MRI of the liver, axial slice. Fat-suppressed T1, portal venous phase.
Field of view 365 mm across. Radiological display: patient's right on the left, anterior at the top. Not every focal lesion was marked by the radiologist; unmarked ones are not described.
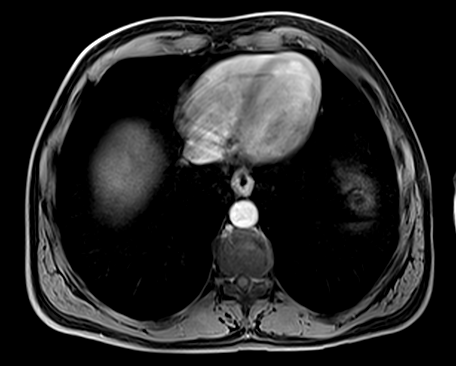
Impression: This patient had no HCC. Chronic liver disease without cirrhosis.
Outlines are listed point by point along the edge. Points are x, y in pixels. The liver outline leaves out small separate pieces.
The outline of the liver runs through (125, 121) (137, 121) (150, 126) (159, 126) (168, 135) (172, 145) (169, 181) (162, 194) (138, 220) (117, 235) (105, 236) (94, 225) (87, 206) (87, 168) (94, 147) (100, 138) (109, 129).